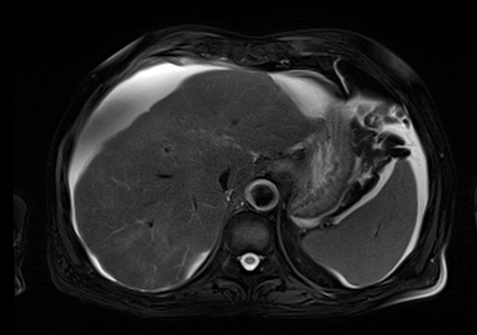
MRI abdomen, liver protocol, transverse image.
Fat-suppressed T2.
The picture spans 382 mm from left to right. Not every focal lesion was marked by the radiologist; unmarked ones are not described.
{"impression": "This patient had no HCC. Background: cirrhosis."}